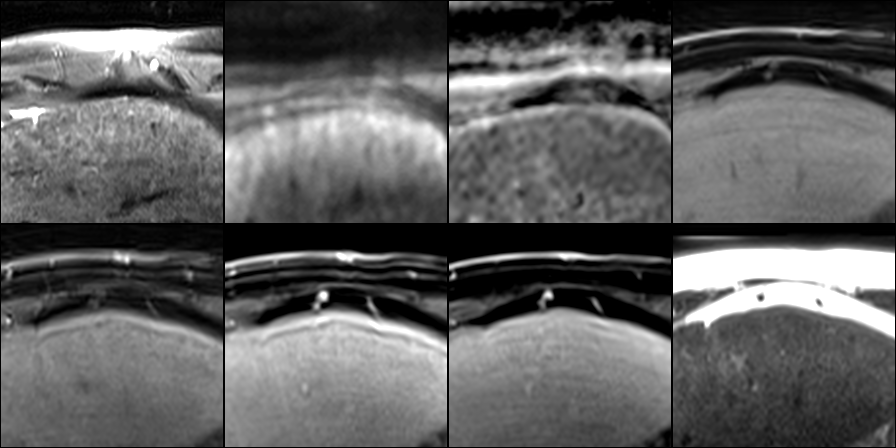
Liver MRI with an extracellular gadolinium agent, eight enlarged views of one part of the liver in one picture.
Top row, left to right: fat-suppressed T2; high-b DWI; ADC map; pre-contrast T1. Bottom row: arterial phase; portal venous phase; delayed phase; T2 HASTE.
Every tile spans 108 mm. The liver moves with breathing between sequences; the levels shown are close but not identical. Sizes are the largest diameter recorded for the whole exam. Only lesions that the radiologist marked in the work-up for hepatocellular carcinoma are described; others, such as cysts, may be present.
This patient had no HCC. The liver is cirrhotic.